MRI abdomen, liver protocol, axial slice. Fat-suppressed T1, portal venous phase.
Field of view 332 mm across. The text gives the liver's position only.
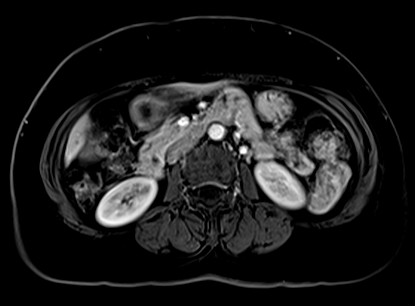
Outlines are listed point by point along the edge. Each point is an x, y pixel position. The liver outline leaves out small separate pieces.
The outline of the liver runs through 82,115 87,115 89,117 89,120 94,126 97,134 97,142 95,147 87,156 68,166 65,161 65,139. Another part of it: 210,82 222,83 225,88 221,92 214,93 212,95 200,95 188,90 193,84 206,84.